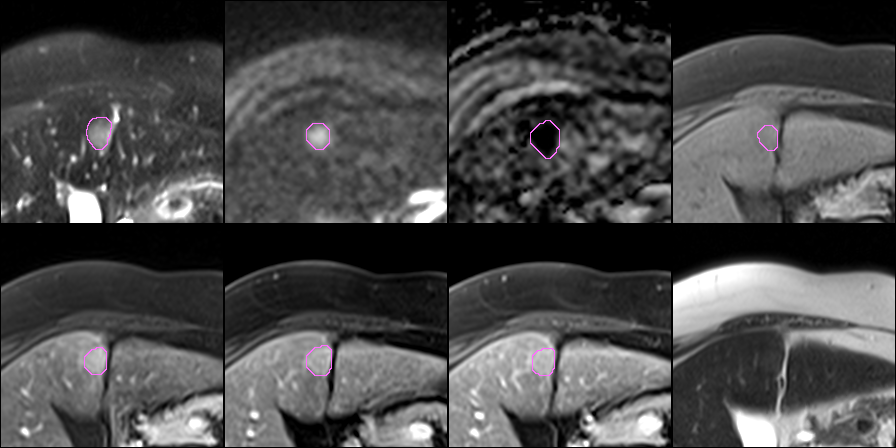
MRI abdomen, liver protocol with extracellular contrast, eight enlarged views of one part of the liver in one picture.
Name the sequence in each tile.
Tiles from left to right. Upper row: fat-suppressed T2; high-b DWI; ADC map; pre-contrast T1. Lower row: arterial phase; portal venous phase; delayed phase; T2 HASTE.
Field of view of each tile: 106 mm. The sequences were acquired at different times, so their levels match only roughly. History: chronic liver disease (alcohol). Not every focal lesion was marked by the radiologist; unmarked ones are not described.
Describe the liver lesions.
There is a 1.4 cm nodule in segment 4. It has high signal on T2. It is much brighter than the liver on high b-value diffusion. It is visible on the ADC map. It is about isointense to the liver on pre-contrast T1. It shows arterial phase hyperenhancement. It is brighter than the liver in the portal venous phase. It is brighter than the liver in the delayed phase. An enhancing capsule was recorded for this lesion. Washout was recorded for this lesion but is not obvious on these views.
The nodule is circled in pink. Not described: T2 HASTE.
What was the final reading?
Nodule of 1.4 cm in segment 4. Major LI-RADS features recorded: arterial phase hyperenhancement, washout and an enhancing capsule. LI-RADS category LR-5 (definitely HCC). Tissue diagnosis: well differentiated HCC.